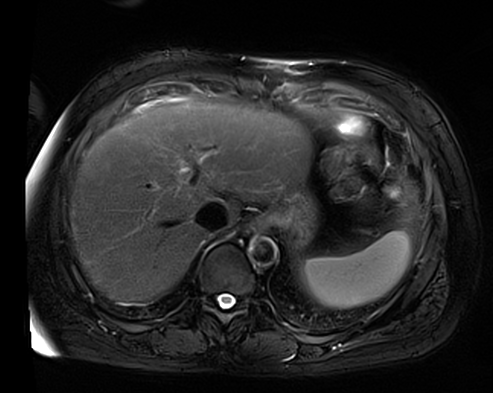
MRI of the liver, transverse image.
Fat-suppressed T2.
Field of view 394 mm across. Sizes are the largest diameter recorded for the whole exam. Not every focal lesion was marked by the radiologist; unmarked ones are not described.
- Findings: A 3.5 cm segment 8 mass is seen. It is mildly hyperintense on T2.
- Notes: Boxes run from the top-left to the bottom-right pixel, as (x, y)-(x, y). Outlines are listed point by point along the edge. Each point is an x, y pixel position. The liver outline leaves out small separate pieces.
- Position: Bounding box of the mass: (79, 153)-(108, 186).
- Impression: On the whole exam it was read as LI-RADS category LR-5 (definitely HCC). Tissue diagnosis: well differentiated HCC.
The outline of the liver runs through (167, 103) (212, 103) (244, 106) (247, 108) (282, 115) (294, 120) (303, 129) (308, 140) (308, 170) (306, 172) (305, 179) (297, 189) (273, 199) (251, 199) (247, 202) (243, 202) (236, 193) (219, 187) (213, 187) (213, 193) (228, 199) (233, 199) (241, 204) (236, 215) (231, 217) (230, 208) (216, 198) (200, 203) (198, 207) (195, 208) (190, 218) (191, 222) (201, 231) (200, 240) (192, 249) (183, 269) (168, 289) (153, 298) (147, 298) (145, 300) (123, 300) (114, 297) (97, 285) (83, 263) (76, 236) (76, 199) (79, 193) (80, 183) (82, 181) (83, 169) (93, 148) (126, 121) (157, 106).